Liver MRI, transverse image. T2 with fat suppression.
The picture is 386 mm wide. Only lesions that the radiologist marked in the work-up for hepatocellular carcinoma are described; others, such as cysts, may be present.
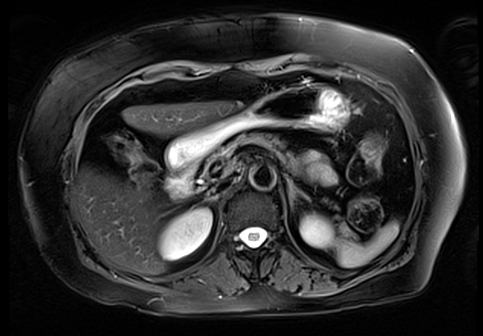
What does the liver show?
No hepatocellular carcinoma was diagnosed in this patient. Chronic liver disease without cirrhosis.
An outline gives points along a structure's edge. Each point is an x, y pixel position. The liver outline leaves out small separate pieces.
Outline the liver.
The outline of the liver runs through 84,170 90,170 111,182 127,186 137,191 149,193 152,200 152,214 156,221 155,248 166,265 166,270 162,274 150,275 144,272 133,271 112,260 98,247 84,224 83,214 81,212 78,178. Another part of it: 211,102 226,102 234,104 234,109 220,117 208,121 196,129 190,129 184,132 173,132 168,135 150,132 133,124 129,124 123,112 125,109 130,107 178,107 190,104 208,104.